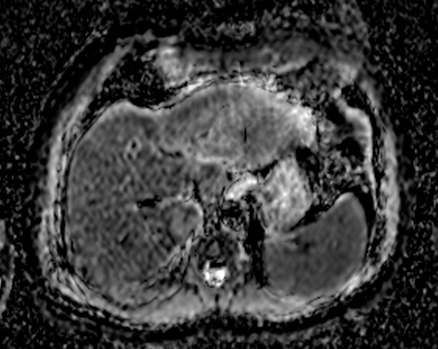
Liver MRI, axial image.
ADC map.
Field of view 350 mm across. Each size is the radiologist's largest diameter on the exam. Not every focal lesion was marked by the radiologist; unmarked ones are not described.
- Findings: An observation of 3.2 cm in segment 7 is seen. It is bright on the ADC map.